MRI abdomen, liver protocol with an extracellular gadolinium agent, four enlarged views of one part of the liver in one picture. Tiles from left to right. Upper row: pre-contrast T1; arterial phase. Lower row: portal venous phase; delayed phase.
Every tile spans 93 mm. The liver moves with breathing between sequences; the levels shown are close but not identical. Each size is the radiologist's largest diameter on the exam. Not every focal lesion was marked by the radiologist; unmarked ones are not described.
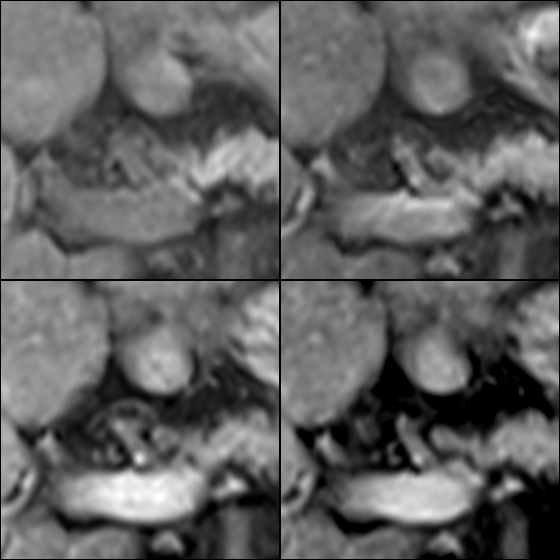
- Findings: This image shows a 25 mm segment III nodule. It is hyperintense on pre-contrast T1. It shows arterial phase hyperenhancement. It is brighter than the liver in the portal venous phase. It is brighter than the liver in the delayed phase. The radiologist also recorded an enhancing capsule. Washout was recorded for this lesion but is not obvious on these views.
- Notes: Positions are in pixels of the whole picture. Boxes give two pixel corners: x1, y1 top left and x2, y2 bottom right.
- Position: Position of the nodule on the arterial phase tile: x1=412 y1=53 x2=463 y2=109. On the delayed phase tile, the nodule lies within x1=415 y1=339 x2=466 y2=390.
- Impression: 25 mm segment III nodule. Major LI-RADS features recorded: arterial phase hyperenhancement, washout and an enhancing capsule. Further features on the exam: fat in the lesion. LI-RADS LR-5. Diagnosed as hepatocellular carcinoma on imaging.